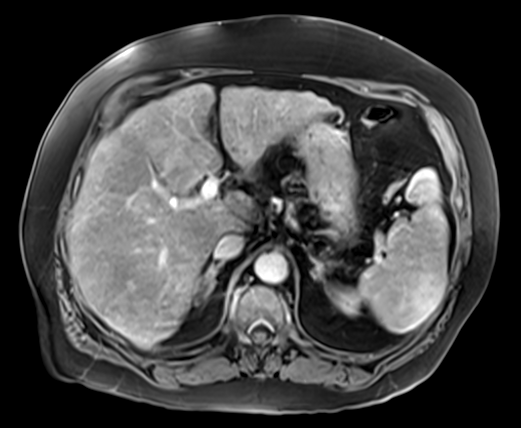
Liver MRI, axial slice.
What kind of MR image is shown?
T1 fat-sat after contrast, portal venous phase.
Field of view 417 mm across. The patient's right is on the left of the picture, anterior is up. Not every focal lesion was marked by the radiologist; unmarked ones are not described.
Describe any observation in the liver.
This image shows a nodule of 11 mm in segment 7. It remains hyperintense to the liver in the portal venous phase without washout and has no enhancing capsule. 14 mm segment 5 nodule. It is about isointense to the liver in the portal venous phase. An enhancing capsule in the portal venous phase was recorded for this lesion. Washout in the portal venous phase was recorded for this lesion and is subtle at most on this image. A 15 mm segment 4 nodule is seen. It remains hyperintense to the liver in the portal venous phase without washout and shows no capsule. It is cut away from its widest part here.
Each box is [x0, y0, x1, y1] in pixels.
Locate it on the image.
Bounding box of the nodule in segment 7: [127, 281, 134, 291]. The nodule in segment 5 lies within [135, 197, 147, 212]. The nodule in segment 4 lies within [165, 160, 174, 170].